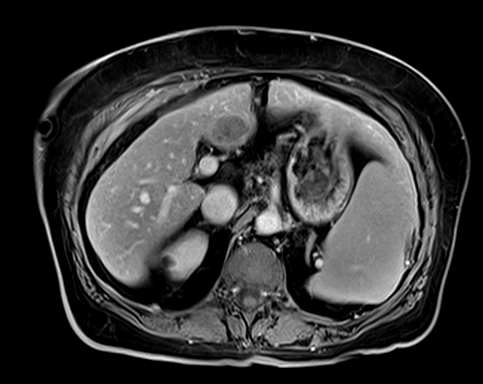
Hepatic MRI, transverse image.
Delayed phase T1 with fat suppression.
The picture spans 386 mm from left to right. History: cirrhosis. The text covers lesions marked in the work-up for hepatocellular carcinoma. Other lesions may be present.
Reading: There is a mass of 44 mm in segment 4. It shows washout in the delayed phase. An enhancing capsule in the delayed phase was recorded for this lesion.
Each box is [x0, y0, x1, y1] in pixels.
Bounding box of the mass: [210, 114, 251, 146].
IMPRESSION: Reading of the full exam: LR-5, definitely HCC. Diagnosed as hepatocellular carcinoma on imaging.